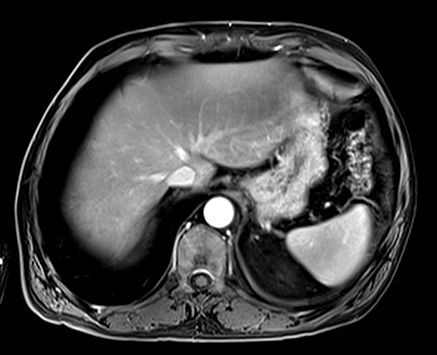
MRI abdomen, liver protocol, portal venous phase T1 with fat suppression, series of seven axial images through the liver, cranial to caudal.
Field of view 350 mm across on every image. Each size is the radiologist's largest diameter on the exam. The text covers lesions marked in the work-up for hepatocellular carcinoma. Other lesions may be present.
Image 1
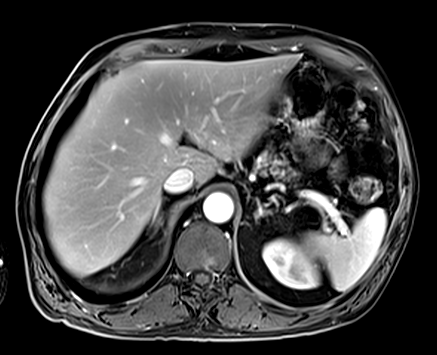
Image 2
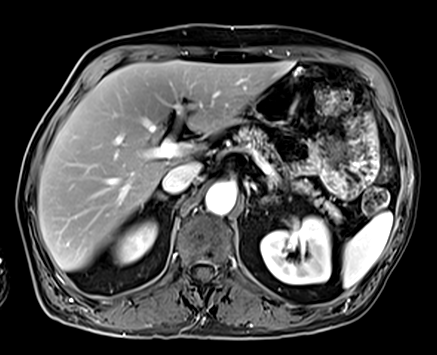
Image 3
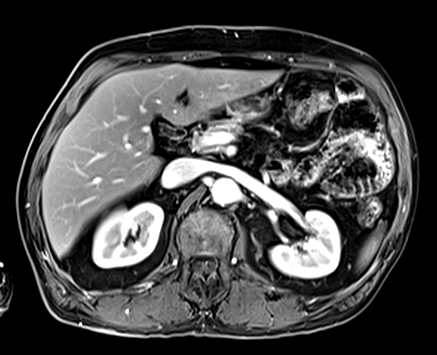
Image 4
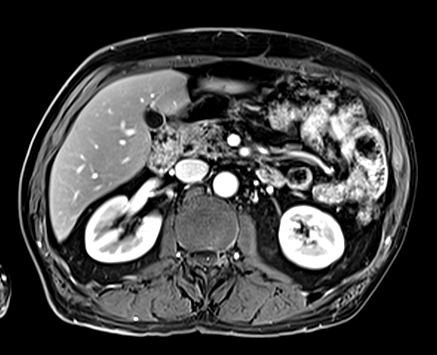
Image 5
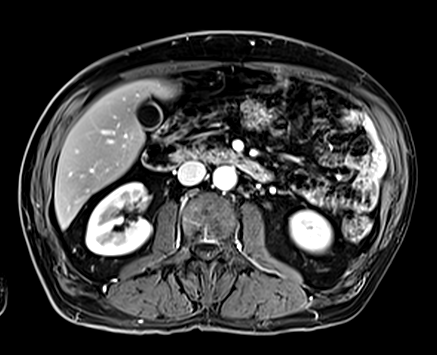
Image 6
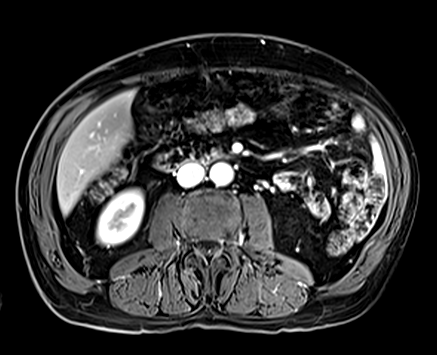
Image 7
Summary: This patient had no HCC. No cirrhosis was recorded.